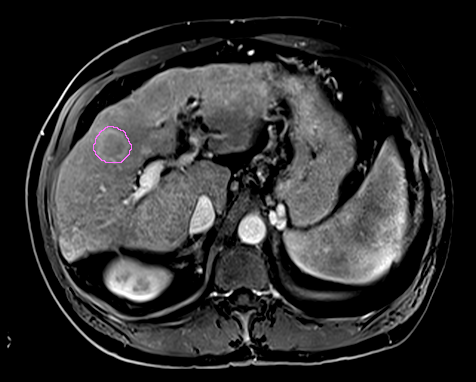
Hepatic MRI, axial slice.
Fat-suppressed T1, portal venous phase.
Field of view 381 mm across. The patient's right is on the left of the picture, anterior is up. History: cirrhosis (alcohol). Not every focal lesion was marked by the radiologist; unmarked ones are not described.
Reading: This image shows a 2.8 cm segment 8 lesion. It shows no washout in the portal venous phase and has an enhancing capsule.
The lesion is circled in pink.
IMPRESSION: Reading of the full exam: LI-RADS category LR-5 (definitely HCC). Diagnosed as hepatocellular carcinoma on imaging.